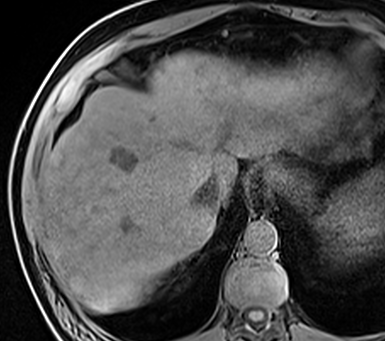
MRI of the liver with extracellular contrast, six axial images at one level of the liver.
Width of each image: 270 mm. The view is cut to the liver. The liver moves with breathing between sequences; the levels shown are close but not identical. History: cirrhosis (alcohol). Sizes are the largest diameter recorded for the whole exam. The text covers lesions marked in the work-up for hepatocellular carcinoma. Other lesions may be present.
Image 1 of 6: Pre-contrast T1 with fat suppression. A 15 mm segment 8 lesion is slightly brighter than the liver on pre-contrast T1.
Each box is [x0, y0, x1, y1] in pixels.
Position of the lesion: [52, 154, 61, 166].
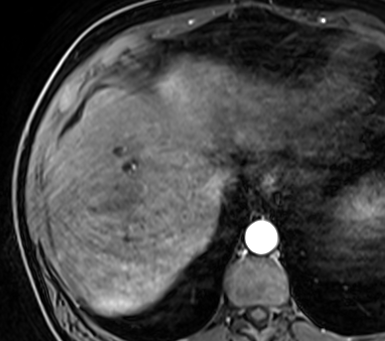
Image 2 of 6: First of three arterial acquisitions.
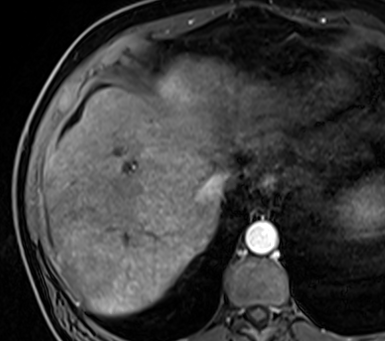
Image 3 of 6: Second of three arterial acquisitions.
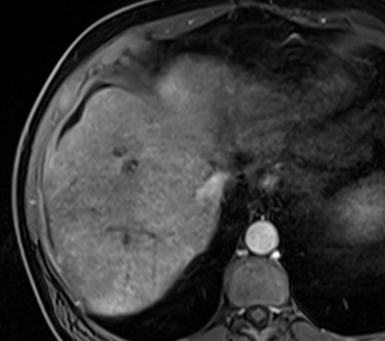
Image 4 of 6: Arterial phase, third of three in one breath-hold. The lesion is about isointense to the liver in the arterial phase. Bounding box of the lesion: [50, 153, 64, 169].
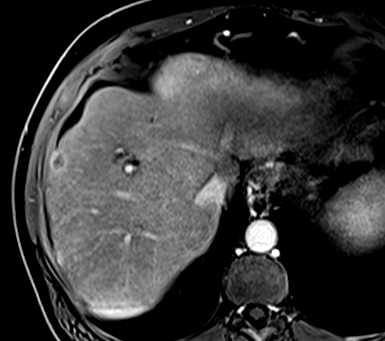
Image 5 of 6: T1 fat-sat after contrast, portal venous phase. The lesion is darker than the liver in the portal venous phase (washout) and is bordered by an enhancing capsule. The lesion lies within [50, 151, 66, 170].
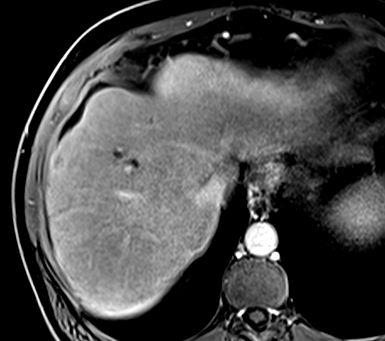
Image 6 of 6: T1 fat-sat after contrast, delayed phase. The lesion shows subtle washout in the delayed phase and has an enhancing capsule. The lesion lies within [52, 153, 64, 171].
Arterial phase hyperenhancement was recorded for this lesion but is not obvious on these images. Further features on the exam: fat in the lesion. LI-RADS LR-5. Diagnosed as hepatocellular carcinoma on imaging.